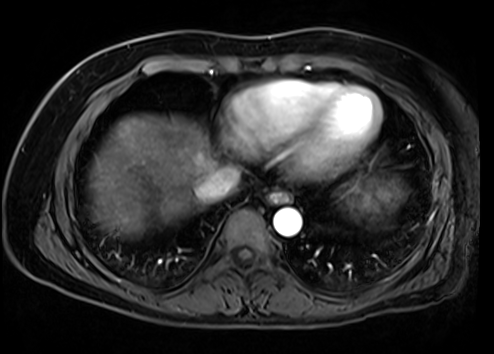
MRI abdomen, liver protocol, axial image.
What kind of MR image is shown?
T1 fat-sat after contrast, arterial phase.
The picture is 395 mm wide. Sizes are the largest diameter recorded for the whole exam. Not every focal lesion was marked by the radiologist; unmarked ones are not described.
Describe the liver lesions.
Nodule of 12 mm in segment IV. It enhances more than the liver in the arterial phase.
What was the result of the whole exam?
Reading of the full exam: LR-4, probably HCC. The radiologist's working diagnosis was a dysplastic nodule.